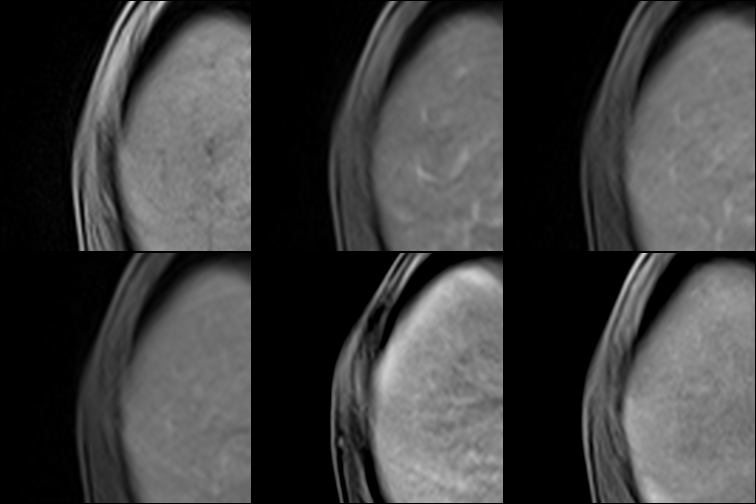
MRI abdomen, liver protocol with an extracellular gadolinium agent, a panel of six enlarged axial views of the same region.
Top row, left to right: pre-contrast T1; first of three early post-contrast acquisitions; second of three early post-contrast acquisitions. Bottom row: third of three early post-contrast acquisitions; portal venous phase; delayed phase.
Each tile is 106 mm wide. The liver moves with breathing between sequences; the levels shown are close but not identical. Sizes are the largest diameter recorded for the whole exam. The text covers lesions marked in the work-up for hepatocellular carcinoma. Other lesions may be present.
Impression: No hepatocellular carcinoma was diagnosed in this patient. Chronic liver disease without cirrhosis.